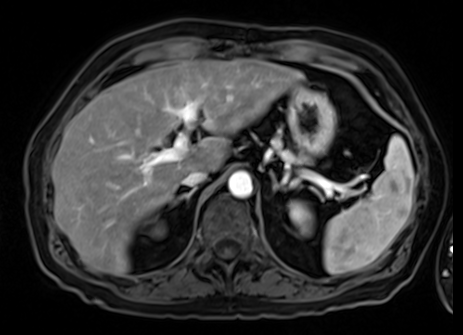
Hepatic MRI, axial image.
T1 fat-sat after contrast, arterial phase.
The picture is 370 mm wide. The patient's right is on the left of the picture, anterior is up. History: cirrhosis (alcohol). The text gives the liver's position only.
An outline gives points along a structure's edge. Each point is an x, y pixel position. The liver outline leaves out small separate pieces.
Liver outline: (188, 60) (273, 61) (288, 69) (292, 69) (295, 84) (275, 99) (252, 122) (231, 131) (222, 141) (219, 148) (219, 154) (215, 162) (198, 180) (183, 188) (170, 200) (146, 214) (140, 220) (132, 244) (132, 271) (124, 276) (109, 275) (82, 258) (69, 245) (56, 222) (53, 194) (53, 170) (61, 133) (72, 115) (83, 107) (89, 100) (106, 89) (147, 72).